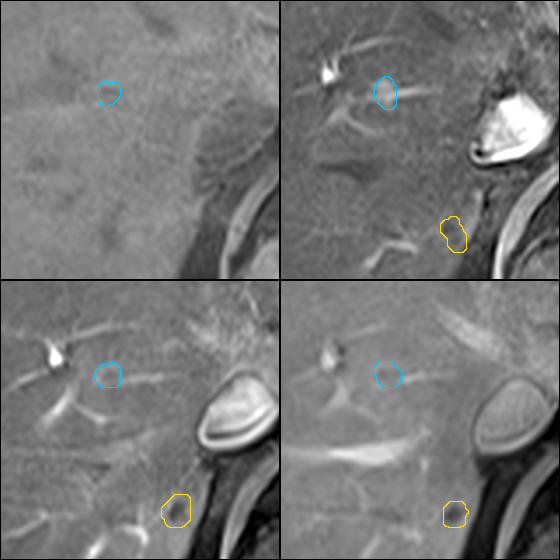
MRI of the liver with gadolinium, a panel of four enlarged axial views of the same region.
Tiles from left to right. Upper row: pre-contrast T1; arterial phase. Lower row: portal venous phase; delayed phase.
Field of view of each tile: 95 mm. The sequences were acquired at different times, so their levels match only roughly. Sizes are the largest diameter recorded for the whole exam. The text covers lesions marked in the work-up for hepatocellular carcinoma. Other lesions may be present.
Findings: This image shows a 1.3 cm segment 8 observation. It is visible on pre-contrast T1. It enhances more than the liver in the arterial phase. It shows subtle washout in the portal venous phase and is bordered by an enhancing capsule. It shows subtle washout in the delayed phase. It is cut away from its widest part on these views.
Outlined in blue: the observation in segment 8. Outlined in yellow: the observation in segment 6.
Impression: Observation of 1.3 cm in segment 8. Further features on the exam: fat in the lesion. LR-5 (definitely HCC). HCC by imaging criteria. Also in view: a 1.2 cm observation in segment 6 (LR-5, HCC by imaging).